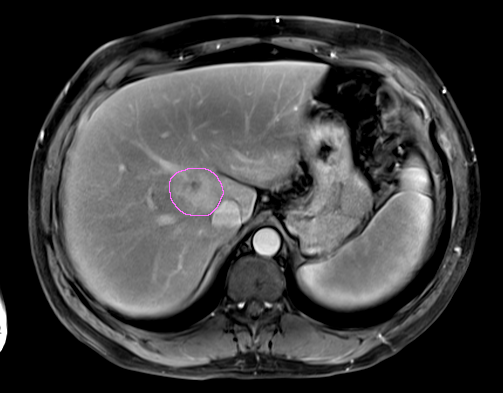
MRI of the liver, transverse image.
Fat-suppressed T1, portal venous phase.
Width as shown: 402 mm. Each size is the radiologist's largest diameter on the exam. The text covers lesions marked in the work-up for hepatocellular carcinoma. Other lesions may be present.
Description: There is a 70 mm lesion in segment 1. It is brighter than the liver in the portal venous phase. It is cut away from its widest part here. The radiologist also recorded an enhancing capsule in the portal venous phase. Washout in the portal venous phase was recorded for this lesion but is not obvious on this image.
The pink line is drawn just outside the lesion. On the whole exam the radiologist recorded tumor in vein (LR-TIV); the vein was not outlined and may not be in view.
Conclusion: Recorded diagnosis: HCC.